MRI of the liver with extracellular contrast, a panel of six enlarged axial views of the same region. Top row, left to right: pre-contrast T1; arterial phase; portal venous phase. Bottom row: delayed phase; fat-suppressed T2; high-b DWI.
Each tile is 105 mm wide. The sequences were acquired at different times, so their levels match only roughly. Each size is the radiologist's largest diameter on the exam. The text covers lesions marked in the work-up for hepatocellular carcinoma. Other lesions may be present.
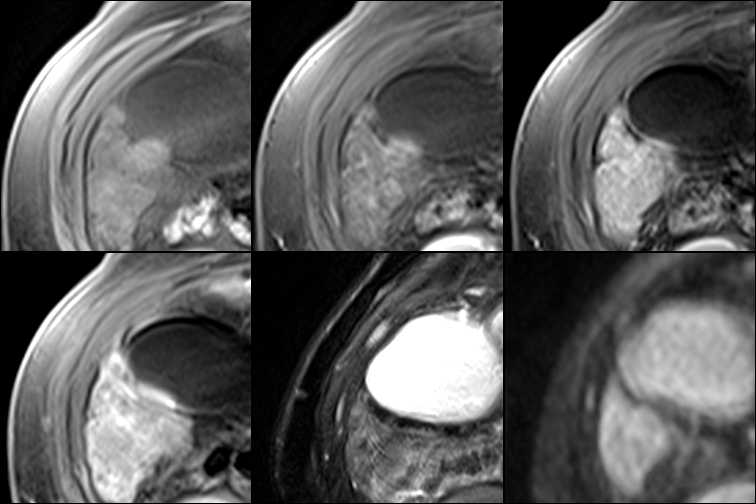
There is a lesion of 18 mm in segment VI. It can be seen on pre-contrast T1. It is visible in the arterial phase. It is darker than the liver in the delayed phase (washout). It has no correlate in the portal venous phase or on high b-value diffusion.
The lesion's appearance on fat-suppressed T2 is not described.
LI-RADS LR-5. Diagnosed as hepatocellular carcinoma on imaging.